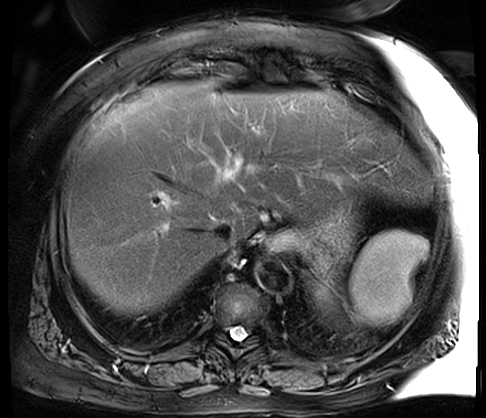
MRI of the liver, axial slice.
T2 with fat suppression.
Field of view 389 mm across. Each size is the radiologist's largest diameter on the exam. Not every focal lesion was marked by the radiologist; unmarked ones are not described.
{"impression": "No HCC was found on this exam. No cirrhosis was recorded."}